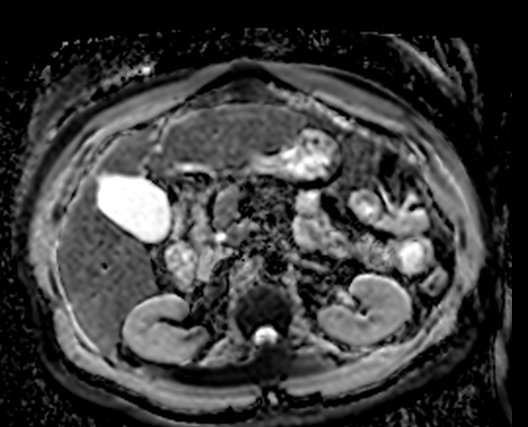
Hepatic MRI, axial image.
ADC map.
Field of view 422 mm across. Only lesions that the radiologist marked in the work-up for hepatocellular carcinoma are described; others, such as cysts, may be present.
IMPRESSION: This patient had no HCC. The liver is cirrhotic.